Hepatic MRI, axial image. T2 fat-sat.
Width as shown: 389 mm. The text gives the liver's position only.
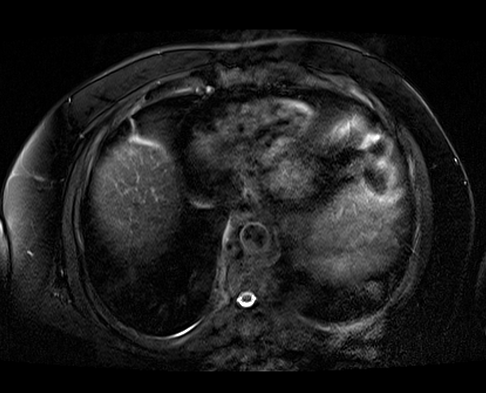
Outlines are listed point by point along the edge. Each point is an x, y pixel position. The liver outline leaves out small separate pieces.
The liver's border passes through (121, 145) (132, 145) (135, 147) (152, 149) (162, 156) (166, 161) (170, 176) (175, 186) (176, 216) (172, 230) (162, 242) (141, 250) (121, 250) (116, 247) (103, 231) (95, 209) (96, 174) (105, 158) (114, 149).